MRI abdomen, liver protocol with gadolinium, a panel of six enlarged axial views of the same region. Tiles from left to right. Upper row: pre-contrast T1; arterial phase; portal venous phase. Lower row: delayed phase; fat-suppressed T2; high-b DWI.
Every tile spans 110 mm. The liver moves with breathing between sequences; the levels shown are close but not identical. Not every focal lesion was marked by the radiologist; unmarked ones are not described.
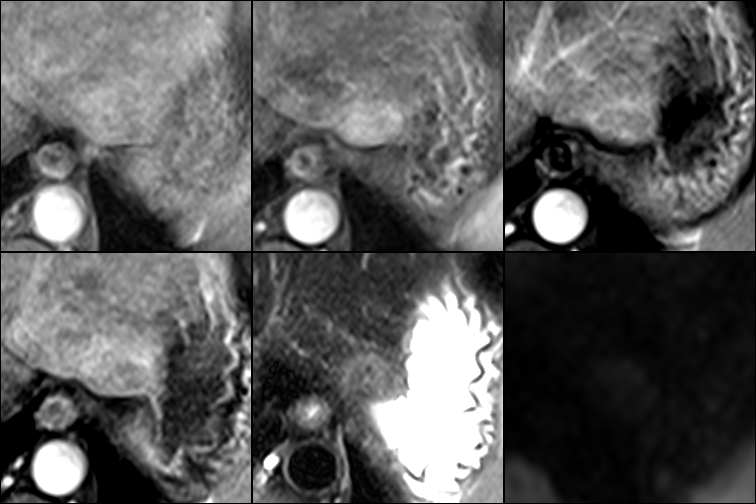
There is a 2.8 cm lesion in segment 2. It shows arterial phase hyperenhancement. It is about isointense to the liver in the portal venous phase and is bordered by an enhancing capsule. It washes out in the delayed phase. It is brighter than the liver on T2. It is markedly hyperintense on high b-value diffusion. It is not visible on pre-contrast T1.
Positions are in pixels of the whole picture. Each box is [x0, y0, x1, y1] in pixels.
Position of the lesion on the delayed phase tile: [88, 361, 147, 391]. LR-5, definitely HCC. Diagnosed as hepatocellular carcinoma on imaging.